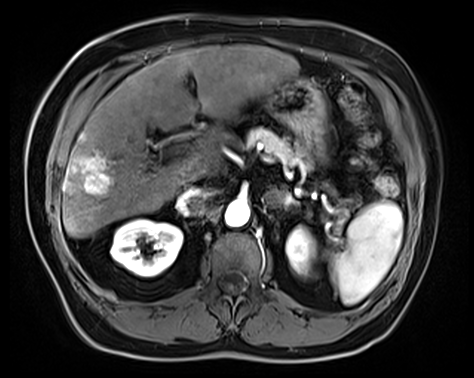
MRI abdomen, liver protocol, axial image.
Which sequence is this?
Arterial phase T1 with fat suppression.
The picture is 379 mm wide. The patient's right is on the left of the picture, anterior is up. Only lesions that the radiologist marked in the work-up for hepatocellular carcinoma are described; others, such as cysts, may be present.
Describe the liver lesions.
There is a 63 mm mass in segments 5, 6, 7 and 8. It shows arterial phase hyperenhancement.
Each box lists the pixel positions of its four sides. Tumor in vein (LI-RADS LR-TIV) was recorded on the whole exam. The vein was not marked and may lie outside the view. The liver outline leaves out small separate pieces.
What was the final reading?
Biopsy: hepatocellular carcinoma.
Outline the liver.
Bounding box of the liver: left=65, top=47, right=295, bottom=233.